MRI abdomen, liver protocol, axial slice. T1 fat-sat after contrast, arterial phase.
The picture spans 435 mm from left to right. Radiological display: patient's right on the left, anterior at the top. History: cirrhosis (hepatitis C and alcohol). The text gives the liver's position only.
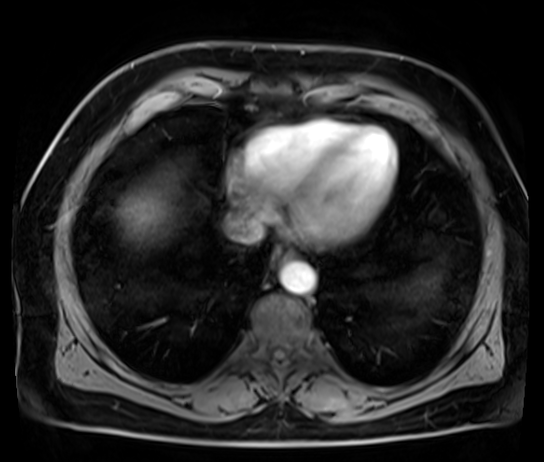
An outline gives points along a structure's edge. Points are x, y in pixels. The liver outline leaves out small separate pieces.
The liver's border passes through (183, 163) (185, 163) (185, 168) (180, 179) (179, 188) (174, 199) (173, 210) (170, 217) (148, 238) (144, 240) (140, 239) (131, 230) (125, 217) (125, 207) (129, 197) (137, 189) (142, 188) (152, 180).